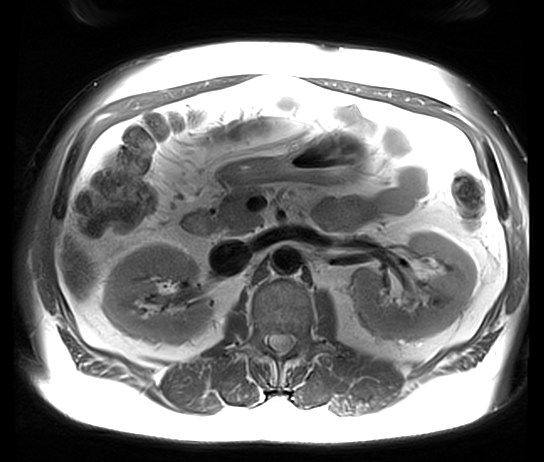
MRI of the liver, transverse image.
T2 with incomplete fat suppression.
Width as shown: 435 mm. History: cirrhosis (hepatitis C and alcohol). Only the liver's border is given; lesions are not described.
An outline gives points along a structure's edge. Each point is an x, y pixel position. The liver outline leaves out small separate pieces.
The liver's border passes through 70,237 78,244 85,254 93,273 92,288 88,296 81,303 76,303 72,297 59,268 62,251.